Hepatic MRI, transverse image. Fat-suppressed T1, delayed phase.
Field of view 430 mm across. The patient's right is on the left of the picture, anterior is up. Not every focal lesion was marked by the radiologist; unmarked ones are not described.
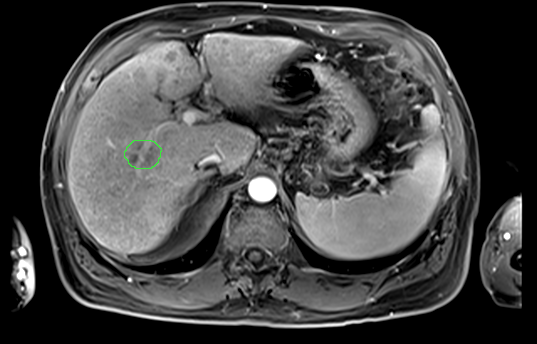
Description: This image shows a lesion of 34 mm in segment V. It washes out in the delayed phase. This slice passes off its center. The radiologist also recorded an enhancing capsule in the delayed phase.
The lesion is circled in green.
Summary: On the whole exam it was read as LI-RADS category LR-5 (definitely HCC). Biopsy showed well differentiated hepatocellular carcinoma.